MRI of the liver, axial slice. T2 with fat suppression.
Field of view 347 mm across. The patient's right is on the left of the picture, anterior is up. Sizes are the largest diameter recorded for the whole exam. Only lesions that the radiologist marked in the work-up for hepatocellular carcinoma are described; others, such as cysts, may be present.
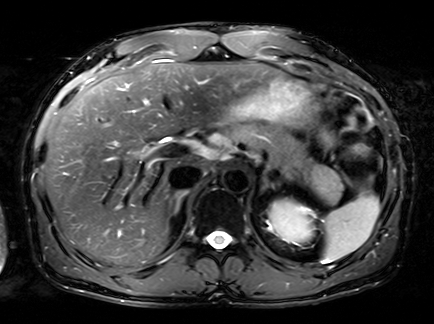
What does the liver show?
No HCC was found on this exam. No cirrhosis was recorded.
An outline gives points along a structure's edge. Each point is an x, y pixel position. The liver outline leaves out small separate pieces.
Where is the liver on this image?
The outline of the liver runs through (257, 64) (263, 64) (277, 73) (228, 104) (215, 117) (180, 127) (176, 131) (165, 136) (143, 137) (140, 145) (129, 150) (131, 154) (141, 158) (147, 165) (151, 165) (155, 161) (160, 160) (190, 157) (199, 157) (207, 162) (205, 167) (181, 164) (171, 167) (167, 171) (165, 241) (162, 247) (154, 254) (134, 264) (111, 261) (88, 249) (67, 230) (54, 211) (47, 195) (47, 146) (56, 123) (86, 93) (110, 77) (132, 74) (148, 65) (240, 67).